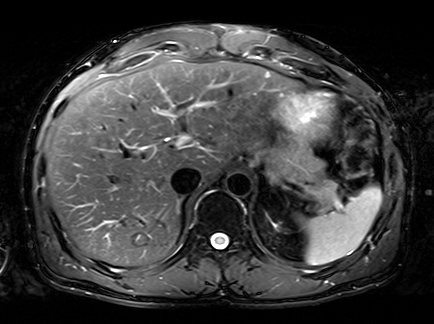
Hepatic MRI, transverse image.
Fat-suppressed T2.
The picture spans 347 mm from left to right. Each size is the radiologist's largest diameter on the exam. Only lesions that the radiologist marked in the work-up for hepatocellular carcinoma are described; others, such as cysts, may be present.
No hepatocellular carcinoma was diagnosed in this patient. Chronic liver disease without cirrhosis.
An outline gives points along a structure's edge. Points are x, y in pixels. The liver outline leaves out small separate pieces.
The outline of the liver runs through 216,63 242,64 244,66 269,71 284,79 297,82 301,84 301,87 294,91 282,94 272,105 267,115 267,124 262,142 251,149 238,151 228,157 215,175 204,180 201,171 194,166 180,166 171,173 171,188 175,193 182,197 179,206 179,224 176,240 163,257 155,261 136,264 116,263 96,256 82,248 66,230 60,214 56,209 52,189 52,177 49,171 49,150 51,142 67,110 78,97 93,87 105,82 124,77 138,76 170,64 182,64 184,66 209,66.